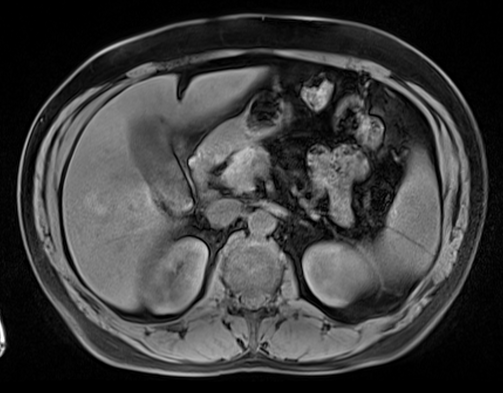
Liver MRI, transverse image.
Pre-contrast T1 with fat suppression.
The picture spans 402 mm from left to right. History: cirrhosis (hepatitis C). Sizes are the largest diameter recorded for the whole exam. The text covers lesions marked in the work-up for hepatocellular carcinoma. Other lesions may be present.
There is an observation of 24 mm in segment 5. It is slightly brighter than the liver on pre-contrast T1.
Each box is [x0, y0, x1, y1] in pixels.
The observation lies within [84, 189, 108, 214]. With all sequences, the radiologist's category is LR-3 (intermediate probability of malignancy). The radiologist's working diagnosis was a dysplastic nodule.